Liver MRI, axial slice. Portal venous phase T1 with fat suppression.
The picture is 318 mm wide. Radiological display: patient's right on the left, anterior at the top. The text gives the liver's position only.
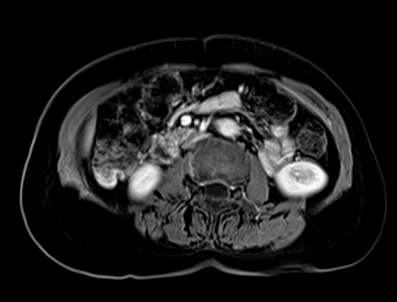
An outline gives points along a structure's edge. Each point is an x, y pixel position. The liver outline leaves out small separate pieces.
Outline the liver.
The outline of the liver runs through 95,114 91,146 88,154 86,156 82,156 81,140 90,119.